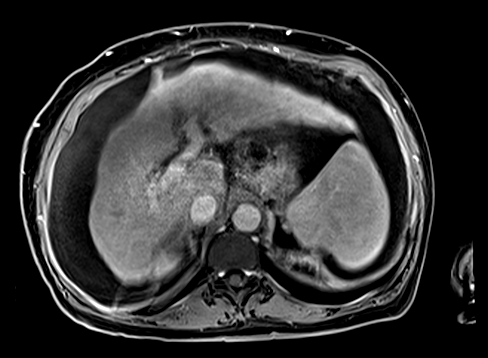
MRI abdomen, liver protocol, transverse image.
T1 fat-sat after contrast, portal venous phase.
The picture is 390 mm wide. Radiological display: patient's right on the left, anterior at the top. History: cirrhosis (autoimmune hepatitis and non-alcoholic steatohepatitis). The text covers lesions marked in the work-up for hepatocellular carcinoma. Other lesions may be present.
FINDINGS: 15 mm lesion in segment VI. It shows washout in the portal venous phase. This slice passes off its center. 18 mm segment III lesion. It has nearly the same signal as the liver in the portal venous phase and shows no capsule. Washout in the portal venous phase was recorded for this lesion and is subtle at most on this image.
Impression: Whole exam. The lesion in segment VI: LR-5, HCC by imaging. The lesion in segment III: LR-5, HCC by imaging.